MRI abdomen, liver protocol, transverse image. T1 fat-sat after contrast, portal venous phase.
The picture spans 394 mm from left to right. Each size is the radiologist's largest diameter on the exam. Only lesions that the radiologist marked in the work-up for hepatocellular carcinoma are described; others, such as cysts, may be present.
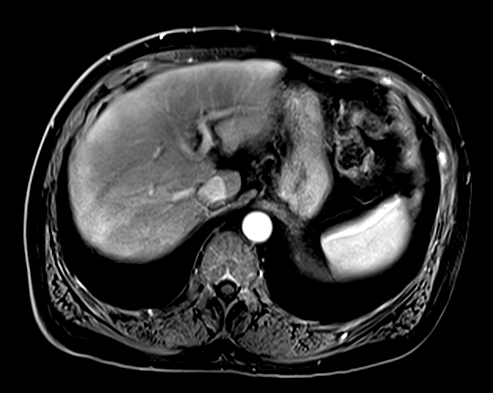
This image shows a mass of 3.5 cm in segment 8. It is brighter than the liver in the portal venous phase and has no enhancing capsule. Washout in the portal venous phase was recorded for this lesion but is not obvious on this image. There is a 9 mm segment 4 nodule. It is about isointense to the liver in the portal venous phase and has no enhancing capsule. The radiologist also recorded washout in the portal venous phase, which is at most subtle on this image.
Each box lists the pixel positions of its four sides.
The mass in segment 8 lies within left=88, top=109, right=118, bottom=141. Bounding box of the nodule in segment 4: left=176, top=86, right=184, bottom=93. Whole exam. The mass in segment 8: LR-5, biopsy-proven HCC. The nodule in segment 4: LR-4, presumed dysplastic nodule.